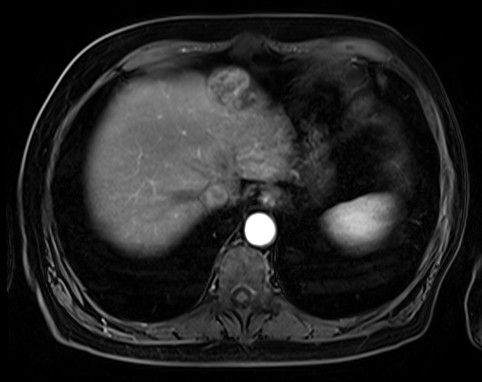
Liver MRI, transverse image.
T1 fat-sat after contrast, arterial phase.
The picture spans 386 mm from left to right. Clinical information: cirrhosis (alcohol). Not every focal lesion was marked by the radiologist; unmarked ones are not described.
Findings: A 6.2 cm lesion in segments 2 and 3 is seen. It is darker than the liver in the arterial phase. It is cut away from its widest part here. Arterial phase hyperenhancement was recorded for this lesion but is not obvious on this image.
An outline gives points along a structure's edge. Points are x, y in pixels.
The outline of the lesion runs through 222,69 252,80 258,87 259,99 239,109 223,103 215,106 211,91 204,83 215,71.
Summary: Reading of the full exam: LR-5, definitely HCC. Diagnosed as hepatocellular carcinoma on imaging.